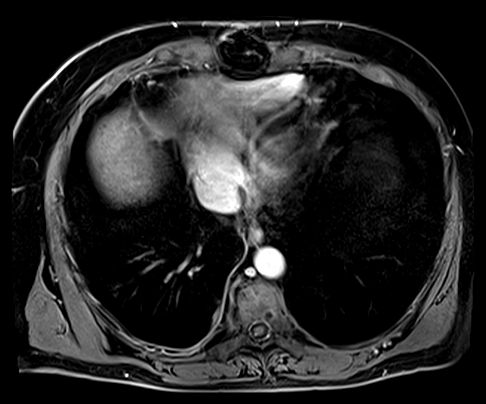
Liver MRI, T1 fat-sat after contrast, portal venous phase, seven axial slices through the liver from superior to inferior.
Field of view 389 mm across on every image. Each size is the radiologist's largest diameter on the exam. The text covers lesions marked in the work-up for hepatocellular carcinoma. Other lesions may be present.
Image 1
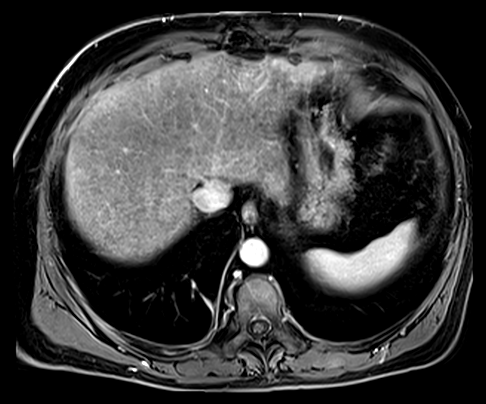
Image 2
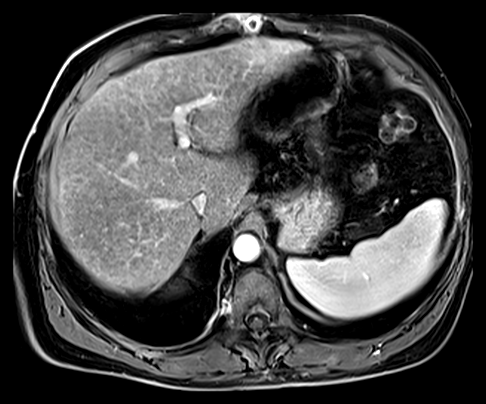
Image 3
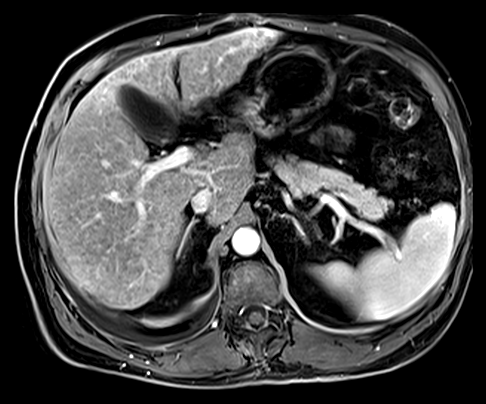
Image 4
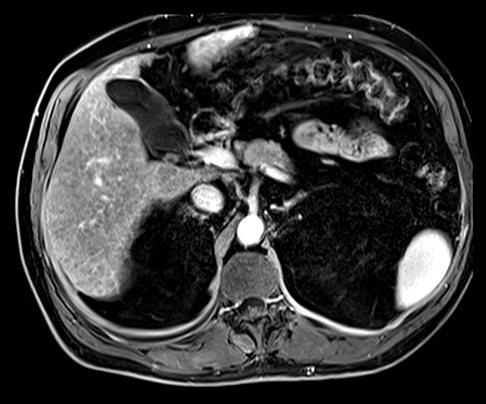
Image 5
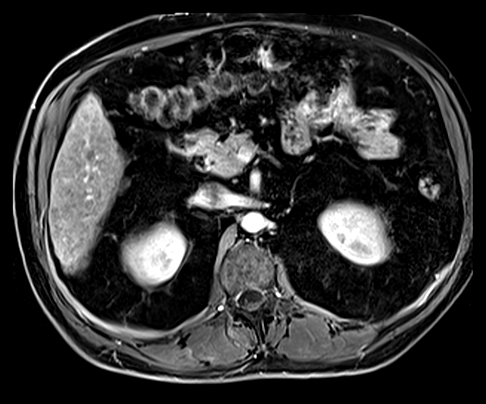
Image 6
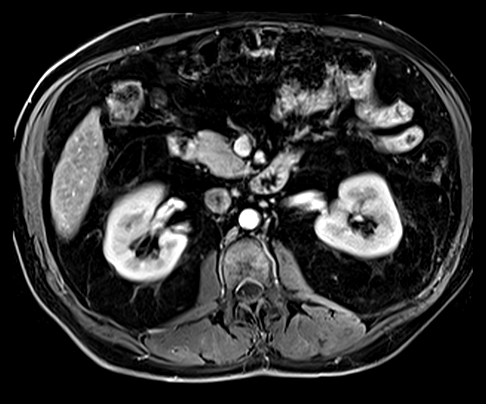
Image 7
- Impression: This patient had no HCC. Known cirrhosis.